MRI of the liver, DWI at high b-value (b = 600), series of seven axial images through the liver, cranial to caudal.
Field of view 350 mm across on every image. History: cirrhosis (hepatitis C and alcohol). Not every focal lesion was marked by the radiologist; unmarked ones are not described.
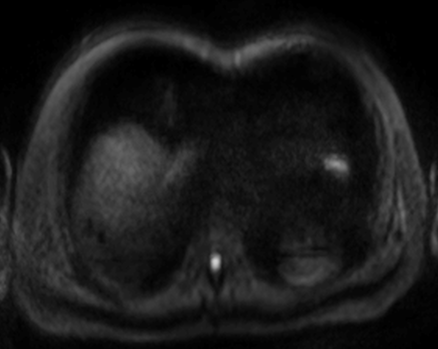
Image 1
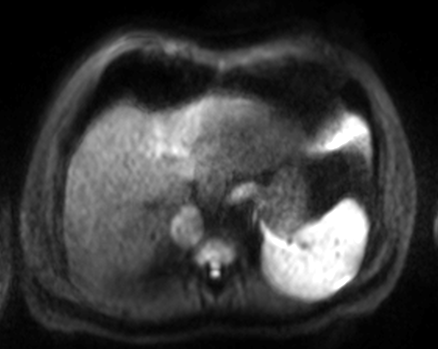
Image 2: A 3.2 cm segment VII mass is brighter than the liver on high b-value diffusion.
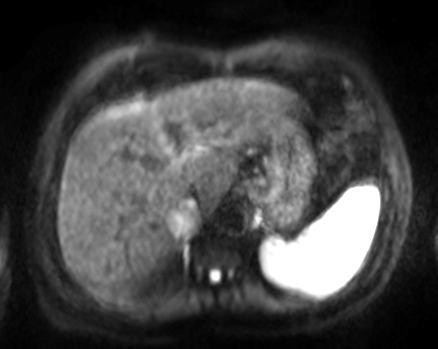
Image 3: The mass is seen again.
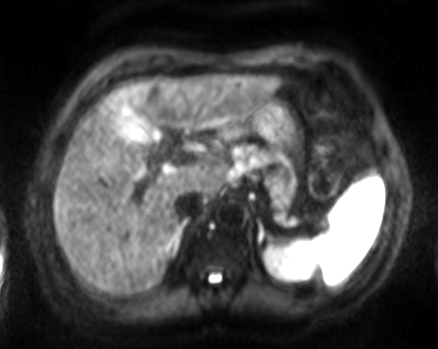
Image 4
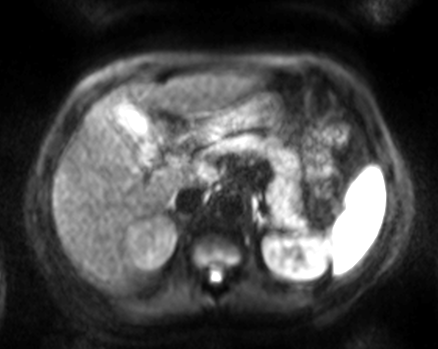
Image 5
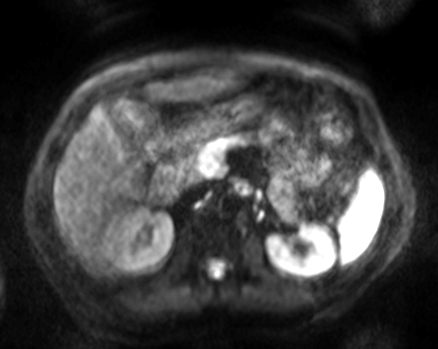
Image 6
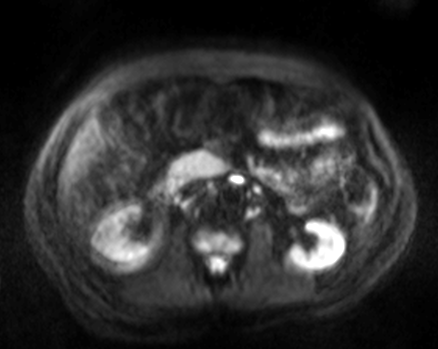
Image 7
{"impression": "Marked on the whole exam (one): mass of 3.2 cm in segment VII, LR-5, biopsy-proven HCC. Single tumor, early stage by the Barcelona criteria. Background liver as recorded for the exam: moderate cirrhotic distortion."}